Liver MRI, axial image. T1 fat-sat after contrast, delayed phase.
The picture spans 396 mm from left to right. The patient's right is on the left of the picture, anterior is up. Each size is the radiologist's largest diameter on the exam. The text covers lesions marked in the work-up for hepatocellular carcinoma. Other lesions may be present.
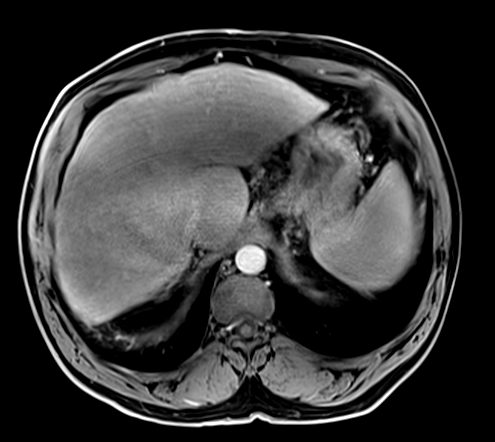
IMPRESSION: No HCC was found on this exam. Known cirrhosis.